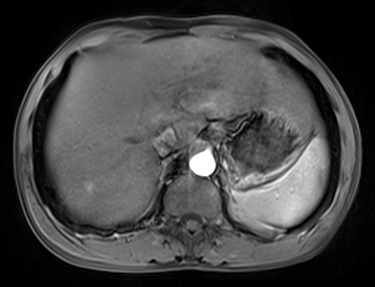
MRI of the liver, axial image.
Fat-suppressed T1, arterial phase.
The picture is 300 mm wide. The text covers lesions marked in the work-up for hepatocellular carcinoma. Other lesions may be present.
Reading: This image shows an observation of 10 mm in segment VII. It is brighter than the liver in the arterial phase. This image shows an 18 mm observation in segment II. It is about isointense to the liver in the arterial phase. It is cut away from its widest part here. The radiologist also recorded arterial phase hyperenhancement, which is hard to see on this image.
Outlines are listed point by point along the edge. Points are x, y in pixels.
The outline of the observation in segment VII runs through 85,182 90,182 92,186 89,188 85,187. Outline of the observation in segment II: 208,57 216,57 218,60 218,65 214,68 206,67 206,59.